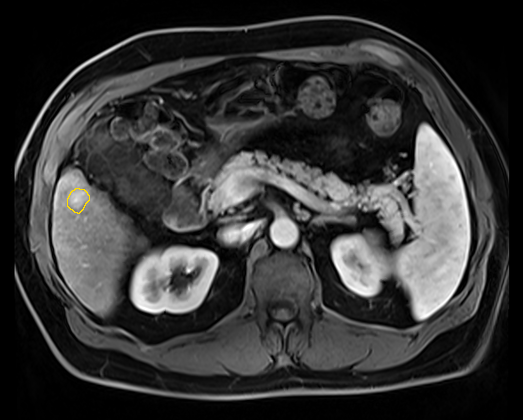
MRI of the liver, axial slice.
Arterial phase T1 with fat suppression.
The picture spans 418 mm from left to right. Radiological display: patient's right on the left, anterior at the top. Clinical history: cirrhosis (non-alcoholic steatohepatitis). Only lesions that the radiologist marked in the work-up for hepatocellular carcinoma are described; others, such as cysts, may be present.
FINDINGS: This image shows an observation of 1.8 cm in segment 5. It is hyperenhancing in the arterial phase.
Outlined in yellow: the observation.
Conclusion: With all sequences, the radiologist's category is LR-4, probably HCC. Recorded as a presumed dysplastic nodule; not diagnosed as HCC.